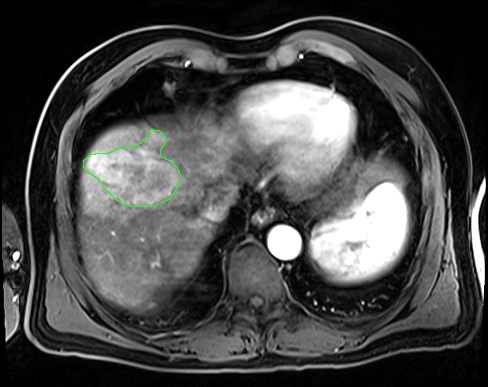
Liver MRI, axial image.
T1 fat-sat after contrast, arterial phase.
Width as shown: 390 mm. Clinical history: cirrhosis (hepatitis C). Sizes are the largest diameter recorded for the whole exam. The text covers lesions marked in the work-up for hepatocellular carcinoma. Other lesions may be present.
Reading: There is a 7.0 cm segment 8 lesion. It shows arterial phase hyperenhancement.
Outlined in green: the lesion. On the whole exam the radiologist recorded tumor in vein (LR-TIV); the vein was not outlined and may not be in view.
IMPRESSION: Recorded as hepatocellular carcinoma.